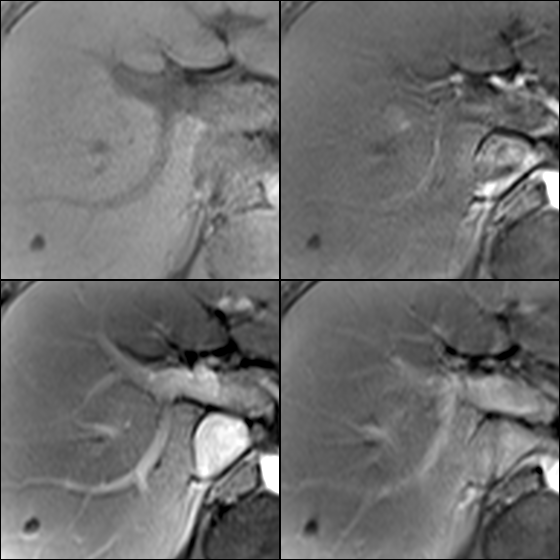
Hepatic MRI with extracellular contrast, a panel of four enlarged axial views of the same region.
Tiles from left to right. Upper row: pre-contrast T1; arterial phase. Lower row: portal venous phase; delayed phase.
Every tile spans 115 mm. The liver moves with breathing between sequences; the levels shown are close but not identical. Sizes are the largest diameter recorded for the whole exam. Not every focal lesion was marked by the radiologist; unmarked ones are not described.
{"findings": "There is a lesion of 14 mm in segment V. It is about isointense to the liver on pre-contrast T1. It is hyperenhancing in the arterial phase. It shows subtle washout in the portal venous phase and shows no capsule. It shows subtle washout in the delayed phase. These views pass off its widest part.",
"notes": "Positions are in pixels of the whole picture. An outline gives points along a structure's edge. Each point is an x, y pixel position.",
"position": "Outline of the lesion on the delayed phase tile: (390, 390) (397, 390) (406, 402) (402, 406) (391, 406) (387, 402).", "impression": "14 mm lesion in segment V. Major LI-RADS features recorded: arterial phase hyperenhancement and washout. LI-RADS category LR-5 (definitely HCC). Diagnosed as hepatocellular carcinoma on imaging."}